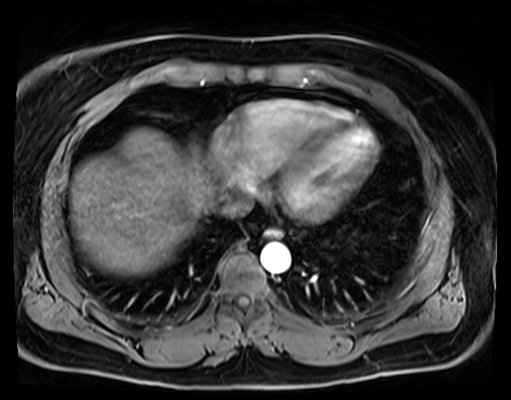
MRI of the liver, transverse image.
Arterial phase T1 with fat suppression.
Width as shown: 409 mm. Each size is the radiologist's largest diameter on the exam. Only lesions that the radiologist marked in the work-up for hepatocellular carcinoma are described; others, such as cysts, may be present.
Summary: This patient had no HCC. Chronic liver disease without cirrhosis.
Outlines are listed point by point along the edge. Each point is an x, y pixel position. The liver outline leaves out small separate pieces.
Liver outline: 140,129 150,129 160,133 185,148 217,182 217,185 210,209 192,225 184,240 161,264 146,271 127,274 108,269 87,248 76,226 73,216 73,190 78,172 86,159 96,153 109,151 132,133.